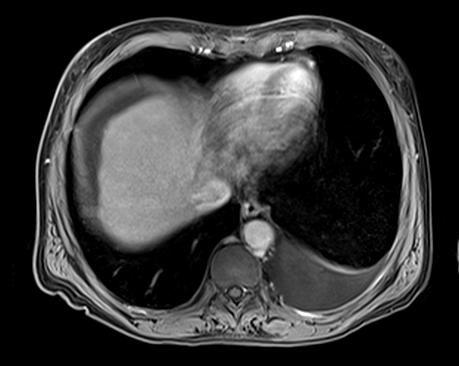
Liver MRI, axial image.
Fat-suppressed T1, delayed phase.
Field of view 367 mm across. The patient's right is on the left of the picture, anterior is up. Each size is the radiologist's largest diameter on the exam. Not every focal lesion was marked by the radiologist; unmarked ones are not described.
{"findings": "There is a lesion of 16 mm in segment 8. It has nearly the same signal as the liver in the delayed phase. An enhancing capsule in the delayed phase was recorded for this lesion. Washout in the delayed phase was recorded for this lesion and is subtle at most on this image.",
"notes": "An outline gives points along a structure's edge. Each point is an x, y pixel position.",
"position": "Outline of the lesion: 189,170 193,171 193,176 188,180 181,181 181,176.", "impression": "Reading of the full exam: LR-5, definitely HCC. Diagnosed as hepatocellular carcinoma on imaging."}